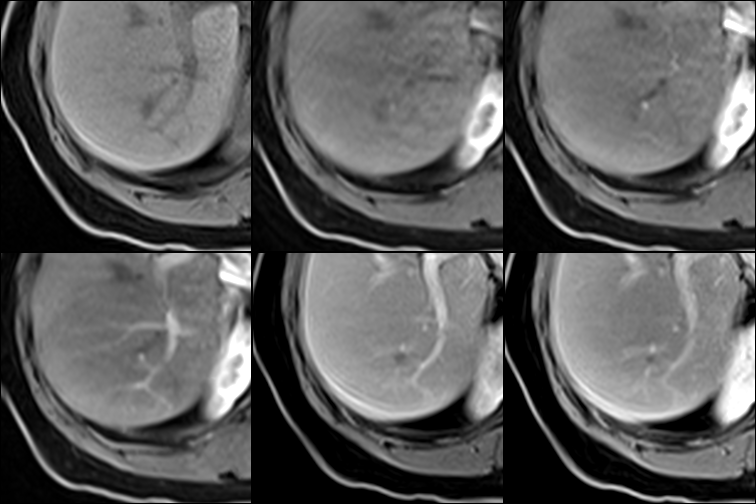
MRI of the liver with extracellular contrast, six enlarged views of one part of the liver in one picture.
Top row, left to right: pre-contrast T1; arterial phase, first of three in one breath-hold; second of three arterial acquisitions. Bottom row: arterial phase, third of three in one breath-hold; portal venous phase; delayed phase.
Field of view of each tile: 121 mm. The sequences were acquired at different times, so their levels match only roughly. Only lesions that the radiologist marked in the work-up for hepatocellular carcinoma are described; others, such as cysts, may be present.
- Findings: There is a 14 mm segment 6 nodule. It has low signal on pre-contrast T1. It has nearly the same signal as the liver in the arterial phase. It shows washout in the portal venous phase. It shows washout in the delayed phase.
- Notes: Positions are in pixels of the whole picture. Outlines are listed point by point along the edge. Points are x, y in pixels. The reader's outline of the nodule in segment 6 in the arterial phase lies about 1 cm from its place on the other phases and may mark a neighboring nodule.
- Position: On the third arterial phase tile, the outline of the nodule runs through 150,350 156,350 158,358 153,363 142,363 137,354 148,354.
- Impression: Nodule of 14 mm in segment 6. LR-M (probably or definitely malignant, not specific for HCC). Biopsy showed moderately differentiated hepatocellular carcinoma.